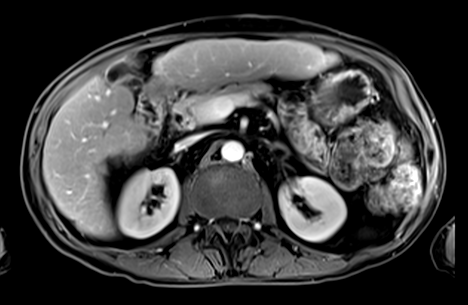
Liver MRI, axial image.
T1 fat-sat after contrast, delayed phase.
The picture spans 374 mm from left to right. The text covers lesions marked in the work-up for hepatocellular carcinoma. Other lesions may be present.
There is a 26 mm segment 3 lesion. It shows washout in the delayed phase. An enhancing capsule in the delayed phase was recorded for this lesion. On the whole exam it was read as LR-5 (definitely HCC). Biopsy: poorly differentiated hepatocellular carcinoma.